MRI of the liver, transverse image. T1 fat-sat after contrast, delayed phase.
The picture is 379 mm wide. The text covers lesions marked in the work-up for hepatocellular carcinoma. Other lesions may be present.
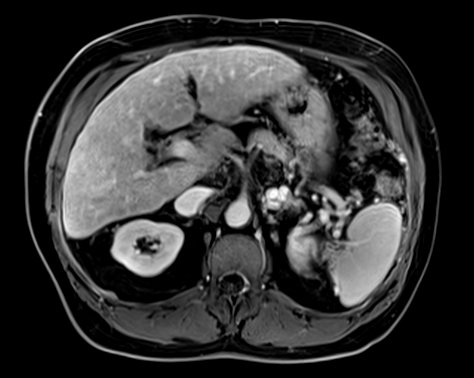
Description: There is a lesion of 63 mm in segments 5, 6, 7 and 8. It remains hyperintense to the liver in the delayed phase without washout and has no enhancing capsule.
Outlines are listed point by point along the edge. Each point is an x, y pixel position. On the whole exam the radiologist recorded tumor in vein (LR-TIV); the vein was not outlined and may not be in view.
Outline of the lesion: 84,132 86,132 94,149 110,163 114,172 113,184 104,196 75,195 67,199 63,197 66,175 71,169 74,160 78,138.
IMPRESSION: Tissue diagnosis: HCC.